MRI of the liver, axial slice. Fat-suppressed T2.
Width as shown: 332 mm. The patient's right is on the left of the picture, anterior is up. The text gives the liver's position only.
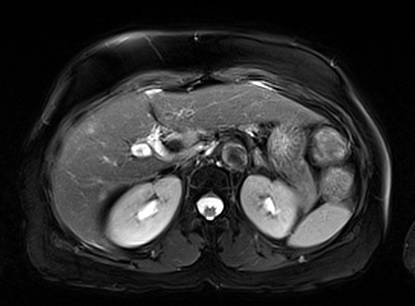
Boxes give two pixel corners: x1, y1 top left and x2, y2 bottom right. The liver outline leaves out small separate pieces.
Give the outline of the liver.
The liver lies within x1=53 y1=83 x2=327 y2=251.